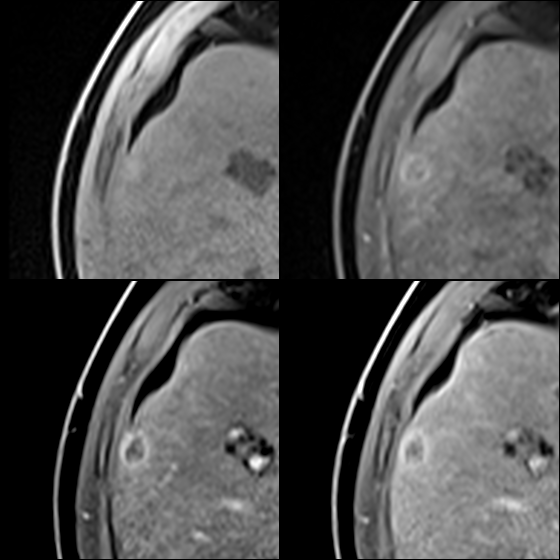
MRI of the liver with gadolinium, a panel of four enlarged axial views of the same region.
Top row, left to right: pre-contrast T1; arterial phase. Bottom row: portal venous phase; delayed phase.
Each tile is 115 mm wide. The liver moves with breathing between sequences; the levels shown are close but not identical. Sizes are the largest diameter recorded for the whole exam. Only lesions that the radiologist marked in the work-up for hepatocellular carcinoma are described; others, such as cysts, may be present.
This image shows a nodule of 15 mm in segment VIII. It is brighter than the liver on pre-contrast T1. It is hyperintense in the arterial phase. It washes out in the portal venous phase and is bordered by an enhancing capsule. It shows washout in the delayed phase.
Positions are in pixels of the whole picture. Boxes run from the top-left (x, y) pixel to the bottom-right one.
On the portal venous phase tile, the nodule lies within (120, 431) to (148, 468). Position of the nodule on the arterial phase tile: (400, 154) to (430, 184). Further features on the exam: fat in the lesion. LR-5, definitely HCC. Diagnosed as hepatocellular carcinoma on imaging.